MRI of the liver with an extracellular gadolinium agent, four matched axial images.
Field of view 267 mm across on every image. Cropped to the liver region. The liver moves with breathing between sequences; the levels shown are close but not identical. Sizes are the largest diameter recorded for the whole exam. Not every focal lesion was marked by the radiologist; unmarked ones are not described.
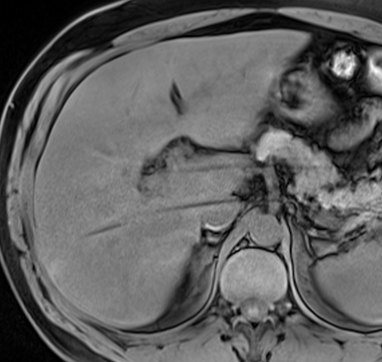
Image 1 of 4: Pre-contrast T1 with fat suppression. A lesion of 1.9 cm in segment VII has nearly the same signal as the liver on pre-contrast T1.
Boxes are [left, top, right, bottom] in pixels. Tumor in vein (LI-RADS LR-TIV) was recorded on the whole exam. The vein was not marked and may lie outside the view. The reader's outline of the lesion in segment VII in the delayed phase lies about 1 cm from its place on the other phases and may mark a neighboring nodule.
Position of the lesion in segment VII: [53, 262, 63, 288].
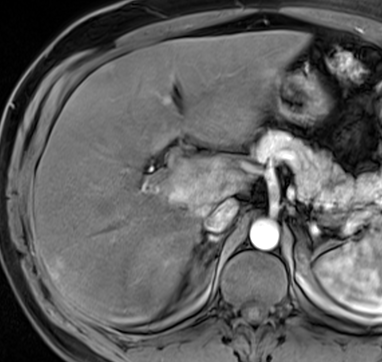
Image 2 of 4: Fat-suppressed T1, arterial phase. The lesion in segment VII is hyperenhancing in the arterial phase. The lesion in segment VII lies within [50, 258, 62, 282].
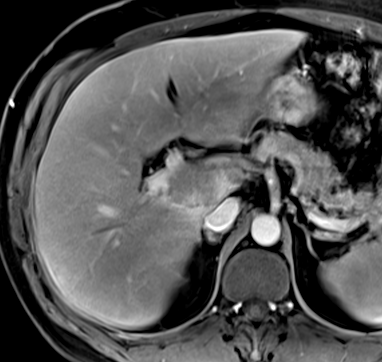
Image 3 of 4: Portal venous phase T1 with fat suppression. The lesion in segment VII is brighter than the liver in the portal venous phase. The lesion in segment VII lies within [53, 265, 63, 284].
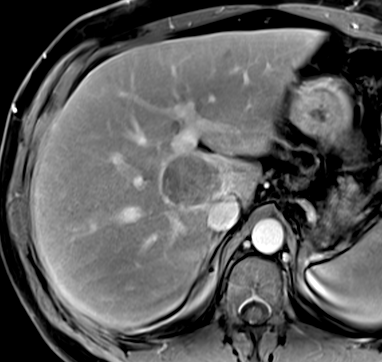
Image 4 of 4: Delayed phase T1 with fat suppression. The lesion in segment VII has nearly the same signal as the liver in the delayed phase. Bounding box of the lesion in segment VII: [57, 270, 64, 285].
Reading: An enhancing capsule in the portal venous phase was recorded for this lesion. Washout in the portal venous phase was recorded for this lesion but is not obvious on these images.
IMPRESSION: Lesion of 1.9 cm in segment VII. LI-RADS LR-5. Biopsy: well differentiated hepatocellular carcinoma. A further 7.0 cm lesion in segment I is also in view (recorded as HCC).